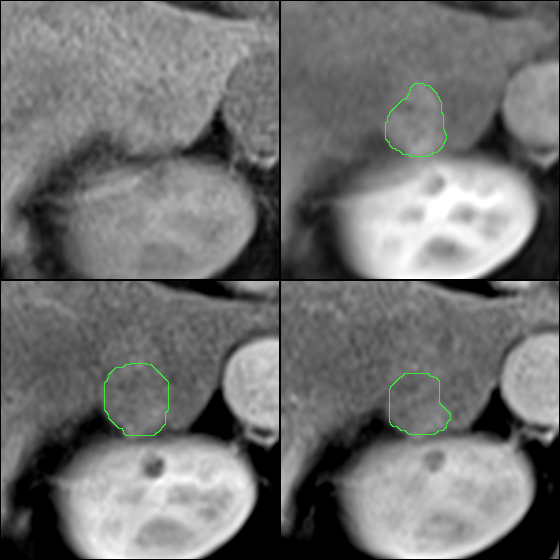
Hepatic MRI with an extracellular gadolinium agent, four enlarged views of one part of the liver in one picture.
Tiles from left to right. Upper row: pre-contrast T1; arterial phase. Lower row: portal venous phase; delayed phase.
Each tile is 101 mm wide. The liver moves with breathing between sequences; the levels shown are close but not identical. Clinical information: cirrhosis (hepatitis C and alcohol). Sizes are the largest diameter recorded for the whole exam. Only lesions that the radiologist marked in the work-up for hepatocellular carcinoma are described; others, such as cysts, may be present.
There is a 32 mm segment 6 observation. It is hyperenhancing in the arterial phase. It shows no washout in the portal venous phase and has a non-enhancing capsule. It has nearly the same signal as the liver in the delayed phase. It is not visible on pre-contrast T1. The radiologist also recorded an enhancing capsule in the delayed phase. Washout in the delayed phase was recorded for this lesion and is subtle at most on these views.
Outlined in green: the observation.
Major LI-RADS features recorded: arterial phase hyperenhancement, washout and an enhancing capsule. LR-5 (definitely HCC). Diagnosed as hepatocellular carcinoma on imaging.